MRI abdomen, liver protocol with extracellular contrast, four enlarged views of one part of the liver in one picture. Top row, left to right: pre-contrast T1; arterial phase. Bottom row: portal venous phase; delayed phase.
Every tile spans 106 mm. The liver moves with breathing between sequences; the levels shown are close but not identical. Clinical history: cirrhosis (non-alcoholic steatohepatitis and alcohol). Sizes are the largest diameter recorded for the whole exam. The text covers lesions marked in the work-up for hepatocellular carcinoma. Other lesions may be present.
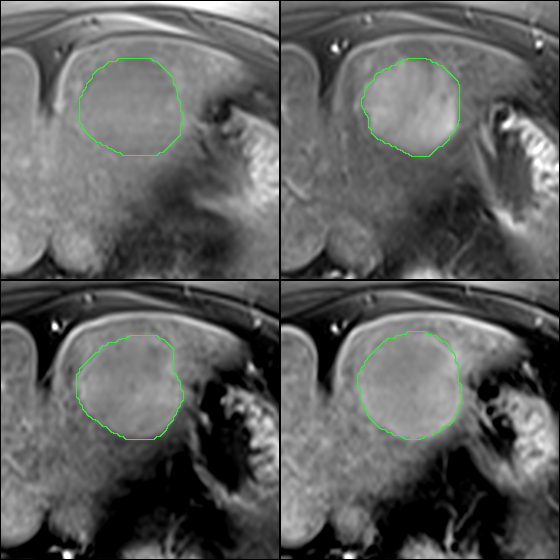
{"findings": "This image shows a 42 mm segment III lesion. It has nearly the same signal as the liver on pre-contrast T1. It shows arterial phase hyperenhancement. It is brighter than the liver in the portal venous phase and is bordered by an enhancing capsule. It has nearly the same signal as the liver in the delayed phase. The radiologist also recorded washout, which is at most subtle on these views.",
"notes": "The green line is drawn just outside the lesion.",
"impression": "42 mm segment III lesion. Major features: arterial phase hyperenhancement, washout and an enhancing capsule. LR-5 (definitely HCC). Diagnosed as hepatocellular carcinoma on imaging."}